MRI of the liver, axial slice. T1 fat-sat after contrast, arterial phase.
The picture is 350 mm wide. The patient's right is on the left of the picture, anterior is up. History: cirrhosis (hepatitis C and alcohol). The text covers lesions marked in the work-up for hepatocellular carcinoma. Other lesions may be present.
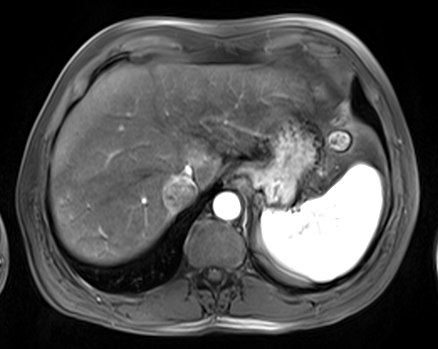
Description: A lesion of 3.2 cm in segment 7 is seen. It enhances more than the liver in the arterial phase.
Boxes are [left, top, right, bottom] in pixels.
Position of the lesion: [163, 176, 197, 214].
Impression: With all sequences, the radiologist's category is LR-5, definitely HCC. Biopsy showed moderately differentiated hepatocellular carcinoma.